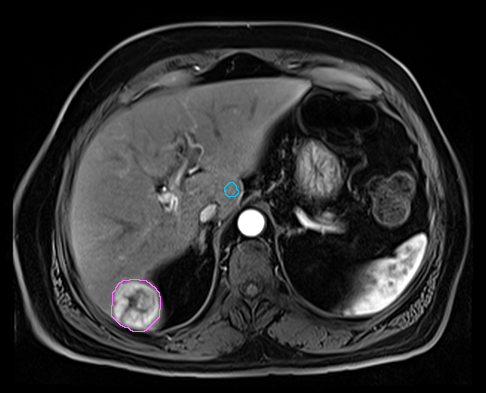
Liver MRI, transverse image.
Arterial phase T1 with fat suppression.
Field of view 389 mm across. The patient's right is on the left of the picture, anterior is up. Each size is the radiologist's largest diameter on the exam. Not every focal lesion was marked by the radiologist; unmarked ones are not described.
FINDINGS: This image shows a lesion of 50 mm in segments VI and VII. It enhances more than the liver in the arterial phase. A 14 mm segment I lesion is seen. It is brighter than the liver in the arterial phase. It is cut away from its widest part here.
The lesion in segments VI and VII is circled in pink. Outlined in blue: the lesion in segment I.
Impression: Whole exam. The lesion in segments VI and VII: LR-5, HCC by imaging. The lesion in segment I: LR-5, HCC by imaging.